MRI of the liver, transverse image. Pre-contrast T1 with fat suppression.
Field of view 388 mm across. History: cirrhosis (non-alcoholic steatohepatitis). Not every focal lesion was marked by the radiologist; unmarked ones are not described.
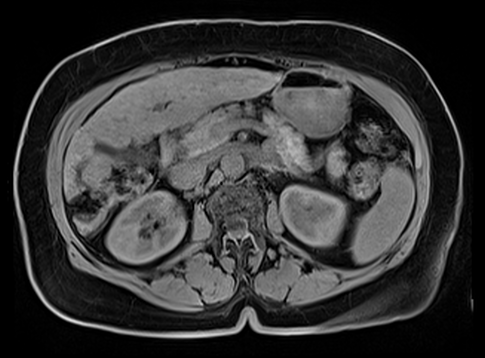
This image shows a 30 mm observation in segment 5. It is about isointense to the liver on pre-contrast T1.
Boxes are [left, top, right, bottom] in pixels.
The observation lies within [83, 157, 109, 187]. With all sequences, the radiologist's category is LI-RADS LR-5. Biopsy showed well differentiated hepatocellular carcinoma.